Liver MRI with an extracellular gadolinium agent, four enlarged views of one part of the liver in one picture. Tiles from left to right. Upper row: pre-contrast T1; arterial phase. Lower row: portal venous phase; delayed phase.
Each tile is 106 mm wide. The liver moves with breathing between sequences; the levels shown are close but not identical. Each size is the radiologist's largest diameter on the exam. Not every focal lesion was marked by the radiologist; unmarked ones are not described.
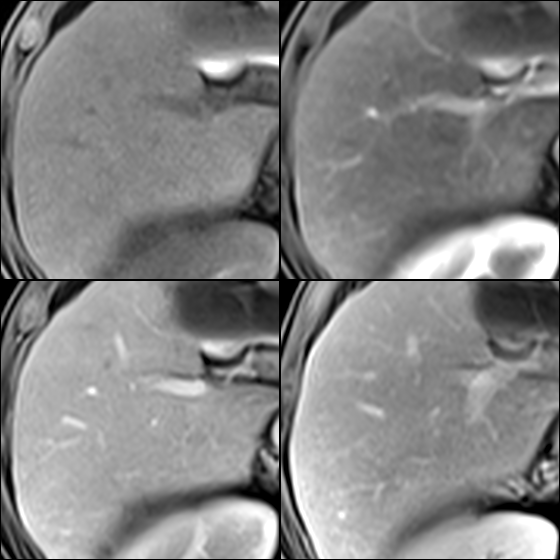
Reading: A 1.0 cm segment 6 observation is seen. It is not visible on pre-contrast T1, in the arterial phase, in the portal venous phase or in the delayed phase.
Summary: 1.0 cm segment 6 observation. LI-RADS LR-4. The major features alone give LR-3; ancillary features allow a step up to LR-4. The radiologist's working diagnosis was a dysplastic nodule.